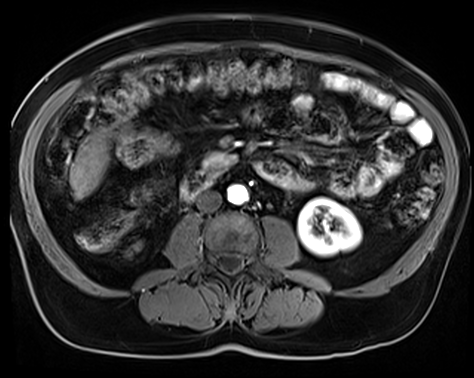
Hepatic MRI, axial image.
T1 fat-sat after contrast, arterial phase.
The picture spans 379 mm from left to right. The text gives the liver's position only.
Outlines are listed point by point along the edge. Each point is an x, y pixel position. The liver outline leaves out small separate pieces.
The outline of the liver runs through 102,135 105,141 105,162 102,167 101,174 92,189 83,193 77,186 77,166 80,161 81,154 87,145 98,136.